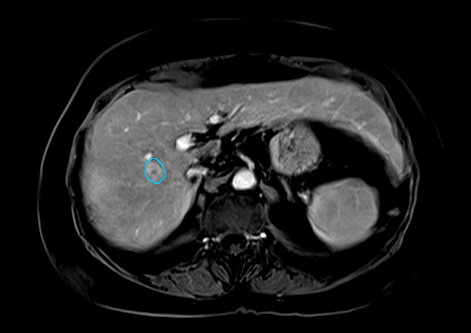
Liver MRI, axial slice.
Portal venous phase T1 with fat suppression.
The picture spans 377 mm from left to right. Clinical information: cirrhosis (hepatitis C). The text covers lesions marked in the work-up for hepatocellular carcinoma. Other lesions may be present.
There is a lesion of 16 mm in segment VIII. It stays brighter than the liver in the portal venous phase (no washout) and is bordered by an enhancing capsule.
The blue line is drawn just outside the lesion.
Recorded as hepatocellular carcinoma.